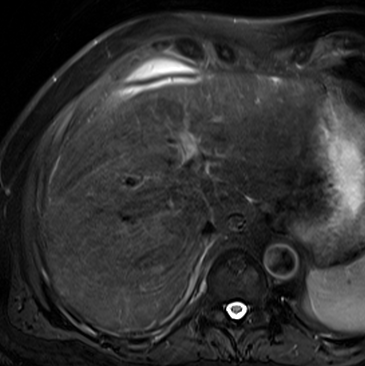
MRI abdomen, liver protocol with extracellular contrast, one level of the liver on six sequences.
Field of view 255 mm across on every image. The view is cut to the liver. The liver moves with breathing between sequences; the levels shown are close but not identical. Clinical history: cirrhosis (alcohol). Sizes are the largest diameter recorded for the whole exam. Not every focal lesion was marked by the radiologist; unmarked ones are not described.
Image 1 of 6: T2 fat-sat.
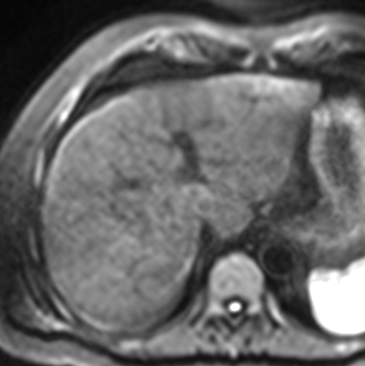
Image 2 of 6: Diffusion-weighted, high b-value, b600.
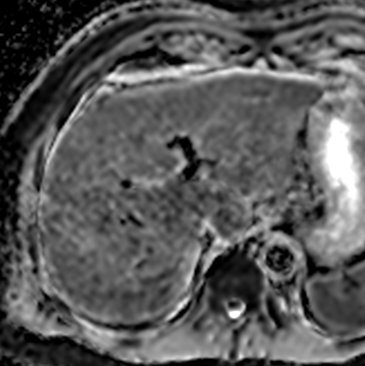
Image 3 of 6: ADC map.
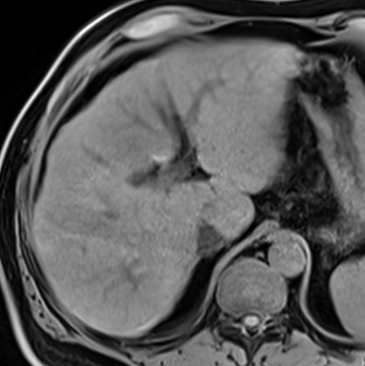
Image 4 of 6: Unenhanced T1 fat-sat.
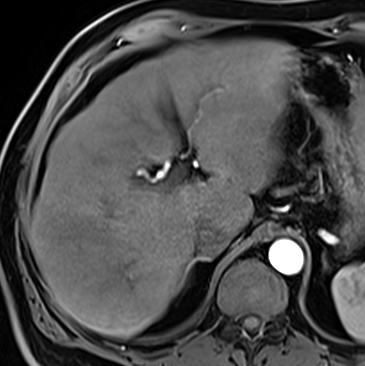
Image 5 of 6: Fat-suppressed T1, arterial phase.
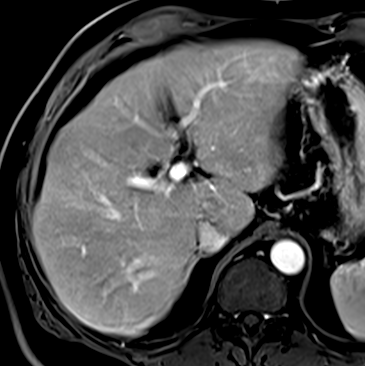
Image 6 of 6: Portal venous phase T1 with fat suppression.
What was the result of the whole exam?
This patient had no HCC.